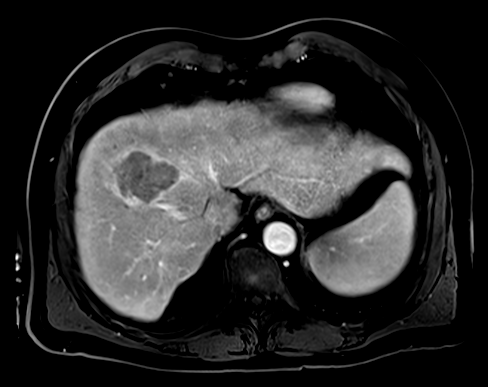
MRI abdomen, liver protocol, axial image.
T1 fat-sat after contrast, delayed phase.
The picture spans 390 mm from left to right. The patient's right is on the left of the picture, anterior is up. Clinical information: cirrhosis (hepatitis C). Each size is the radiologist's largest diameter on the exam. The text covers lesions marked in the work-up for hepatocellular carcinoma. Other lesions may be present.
FINDINGS: A lesion of 70 mm in segment 8 is seen. It shows washout in the delayed phase and has an enhancing capsule.
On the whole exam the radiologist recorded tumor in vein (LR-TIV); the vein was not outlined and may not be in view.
Impression: Recorded as hepatocellular carcinoma.